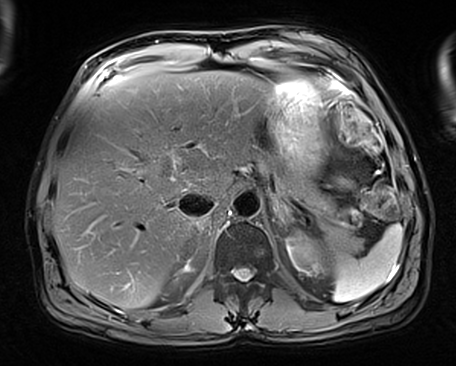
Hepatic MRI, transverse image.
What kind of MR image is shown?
T2 with fat suppression.
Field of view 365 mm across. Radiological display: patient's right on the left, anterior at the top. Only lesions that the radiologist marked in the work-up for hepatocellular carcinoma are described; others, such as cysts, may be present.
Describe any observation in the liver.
This patient had no HCC. Chronic liver disease without cirrhosis.
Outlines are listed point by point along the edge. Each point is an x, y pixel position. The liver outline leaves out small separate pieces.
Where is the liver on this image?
The outline of the liver runs through 205,74 238,75 269,87 261,118 250,130 250,144 244,161 240,162 227,173 229,176 229,185 225,187 218,196 213,198 201,193 189,193 177,202 179,210 192,221 192,231 171,261 162,282 153,294 151,302 146,306 122,306 104,298 82,283 74,273 62,243 61,220 59,218 59,191 61,189 62,175 64,173 65,161 67,159 71,141 94,104 108,92 116,89 122,84 131,83 137,80 144,80 146,78 183,78.